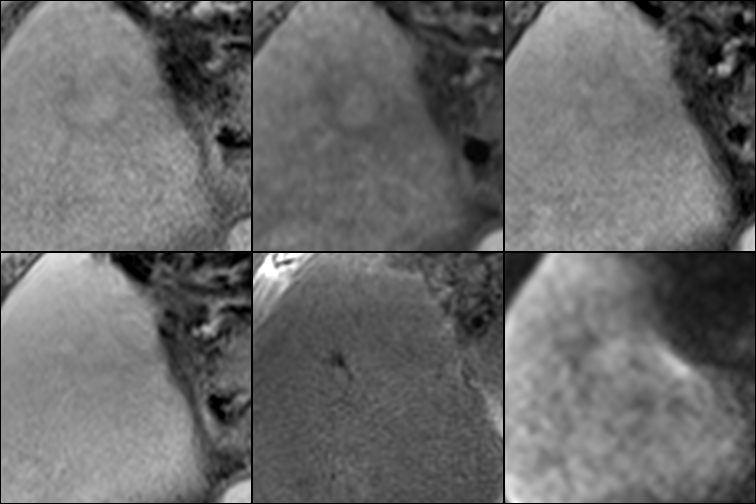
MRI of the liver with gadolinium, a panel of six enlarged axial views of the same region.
Top row, left to right: pre-contrast T1; arterial phase; portal venous phase. Bottom row: delayed phase; fat-suppressed T2; high-b DWI.
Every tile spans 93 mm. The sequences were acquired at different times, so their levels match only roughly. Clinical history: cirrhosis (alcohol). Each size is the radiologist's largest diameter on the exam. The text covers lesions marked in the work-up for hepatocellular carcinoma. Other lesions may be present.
Reading: A 1.8 cm segment V lesion is seen. It is mildly hyperintense on pre-contrast T1. It is brighter than the liver in the arterial phase. It is about isointense to the liver in the portal venous phase. It is darker than the liver in the delayed phase (washout). It is mildly hyperintense on high b-value diffusion. It cannot be told from the liver on T2. The radiologist also recorded an enhancing capsule.
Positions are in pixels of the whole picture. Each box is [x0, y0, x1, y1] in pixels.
On the delayed phase tile, the lesion lies within [93, 350, 121, 371].
IMPRESSION: Lesion of 1.8 cm in segment V. Major LI-RADS features recorded: arterial phase hyperenhancement, washout and an enhancing capsule. LI-RADS category LR-5 (definitely HCC). Diagnosed as hepatocellular carcinoma on imaging.